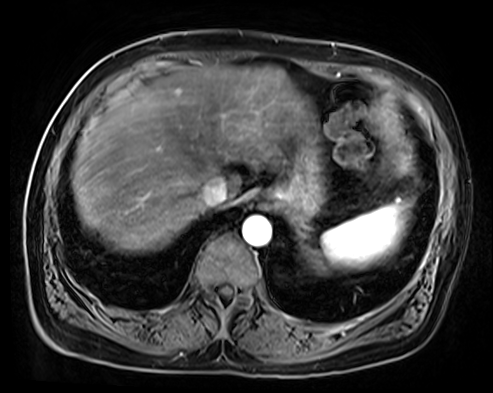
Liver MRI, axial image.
Arterial phase T1 with fat suppression.
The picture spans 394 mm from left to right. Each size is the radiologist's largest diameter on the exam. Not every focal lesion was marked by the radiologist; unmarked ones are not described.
There is a lesion of 9 mm in segment 4. It is hyperenhancing in the arterial phase. Reading of the full exam: LI-RADS category LR-4 (probably HCC). Recorded as a presumed dysplastic nodule; not diagnosed as HCC.